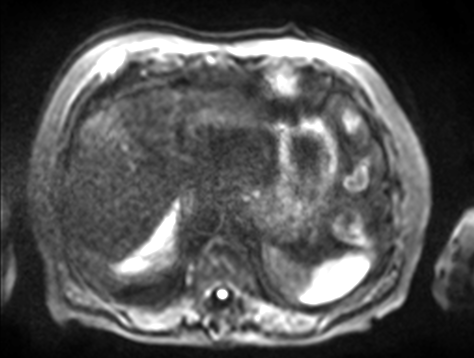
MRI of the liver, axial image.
Diffusion-weighted, high b-value (b = 800 s/mm²).
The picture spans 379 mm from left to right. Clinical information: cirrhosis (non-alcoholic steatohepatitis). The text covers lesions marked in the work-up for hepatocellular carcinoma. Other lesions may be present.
IMPRESSION: No hepatocellular carcinoma was diagnosed in this patient.